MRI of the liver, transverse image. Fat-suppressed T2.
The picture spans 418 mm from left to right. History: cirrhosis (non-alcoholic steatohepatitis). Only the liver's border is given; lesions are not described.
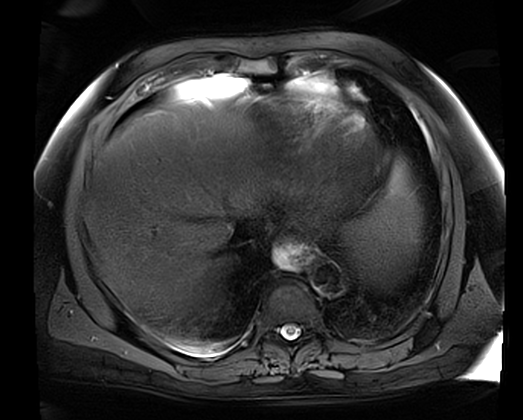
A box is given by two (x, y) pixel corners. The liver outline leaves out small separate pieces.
Bounding box of the liver: (87, 107)-(263, 322).